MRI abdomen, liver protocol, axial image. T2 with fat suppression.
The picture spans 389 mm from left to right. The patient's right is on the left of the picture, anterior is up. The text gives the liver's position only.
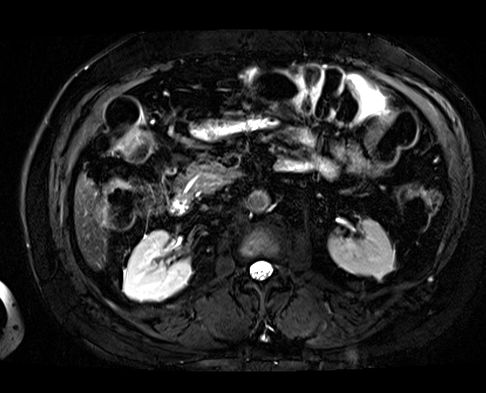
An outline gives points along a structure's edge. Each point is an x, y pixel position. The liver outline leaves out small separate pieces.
The outline of the liver runs through 81,176 94,186 100,224 105,234 104,263 100,267 94,267 88,261 82,250 78,217 76,215 76,187.